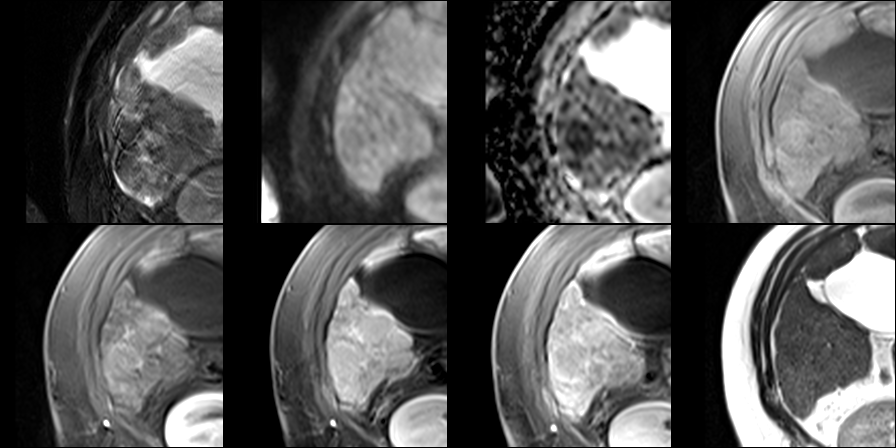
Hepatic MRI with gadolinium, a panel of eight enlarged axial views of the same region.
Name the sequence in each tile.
Top row, left to right: fat-suppressed T2; high-b DWI; ADC map; pre-contrast T1. Bottom row: arterial phase; portal venous phase; delayed phase; T2 HASTE.
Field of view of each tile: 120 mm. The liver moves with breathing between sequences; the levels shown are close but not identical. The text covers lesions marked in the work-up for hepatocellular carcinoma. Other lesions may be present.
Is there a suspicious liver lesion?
There is a lesion of 2.1 cm in segment 6. It has high signal on pre-contrast T1. It is hyperintense in the arterial phase. It is partly darker than the liver in the delayed phase (subtle washout). It is not visible on high b-value diffusion, on the ADC map or in the portal venous phase. No restricted diffusion is seen.
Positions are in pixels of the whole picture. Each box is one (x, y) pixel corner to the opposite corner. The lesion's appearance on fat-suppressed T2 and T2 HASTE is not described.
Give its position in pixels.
Position of the lesion on the arterial phase tile: (109, 344) to (138, 373).
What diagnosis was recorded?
2.1 cm lesion in segment 6. Major LI-RADS features recorded: arterial phase hyperenhancement and washout. LR-5 (definitely HCC). Diagnosed as hepatocellular carcinoma on imaging.